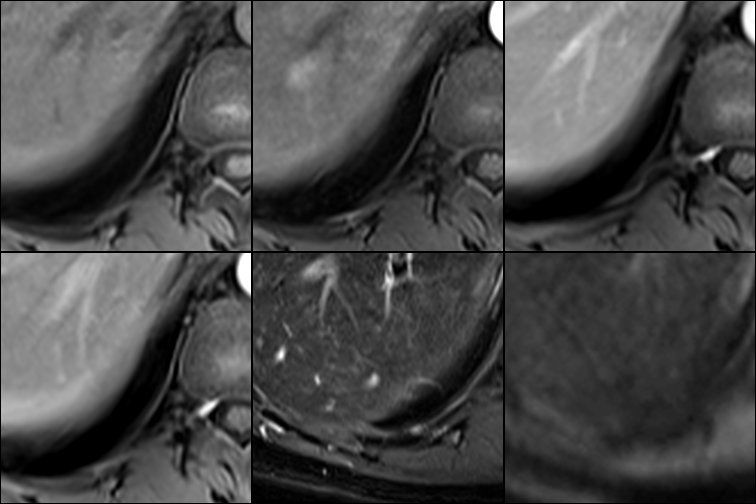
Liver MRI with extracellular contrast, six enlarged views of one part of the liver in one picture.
Top row, left to right: pre-contrast T1; arterial phase; portal venous phase. Bottom row: delayed phase; fat-suppressed T2; high-b DWI.
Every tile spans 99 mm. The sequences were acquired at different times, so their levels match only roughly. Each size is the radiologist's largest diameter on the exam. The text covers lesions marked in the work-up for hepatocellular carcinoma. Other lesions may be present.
No HCC was found on this exam. No cirrhosis was recorded.